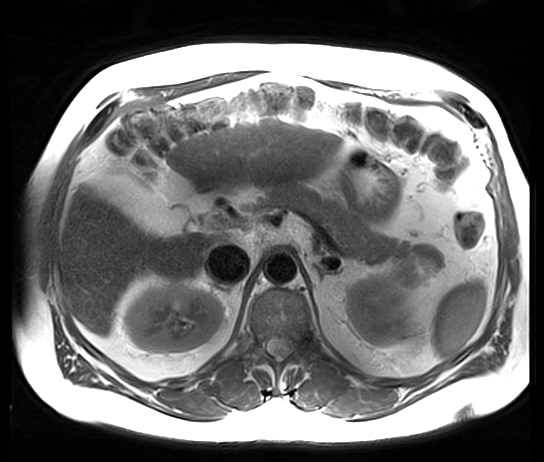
MRI abdomen, liver protocol, axial image.
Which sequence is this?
T2 with incomplete fat suppression.
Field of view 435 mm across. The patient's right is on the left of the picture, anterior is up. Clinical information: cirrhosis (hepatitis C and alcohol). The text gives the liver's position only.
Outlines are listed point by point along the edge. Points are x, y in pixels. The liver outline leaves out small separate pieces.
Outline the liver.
Liver outline: 90,195 93,195 128,217 142,232 147,244 150,246 170,241 197,241 201,243 199,266 192,272 189,278 181,281 166,281 144,271 131,282 117,304 117,309 110,323 110,333 108,335 96,335 88,325 72,313 67,304 66,277 64,274 64,266 62,264 64,227 66,225 67,214 71,209 71,205. A separate part of the liver in this plane: 271,120 275,120 279,123 295,123 297,125 314,126 322,130 328,135 327,137 330,140 330,150 322,157 296,171 283,172 272,176 246,177 244,179 234,179 232,181 219,182 217,184 207,184 190,174 177,171 173,165 171,152 176,146 184,141 200,135 208,135 210,133 229,130 236,126.